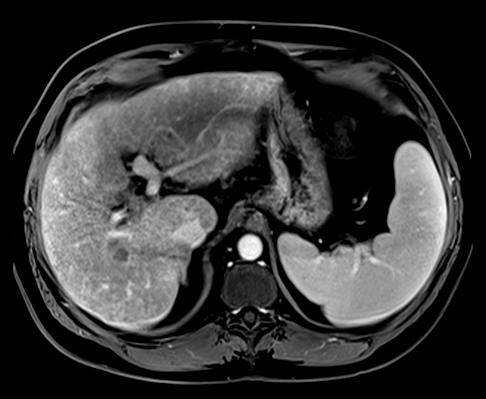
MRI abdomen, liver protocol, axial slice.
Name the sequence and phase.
Fat-suppressed T1, delayed phase.
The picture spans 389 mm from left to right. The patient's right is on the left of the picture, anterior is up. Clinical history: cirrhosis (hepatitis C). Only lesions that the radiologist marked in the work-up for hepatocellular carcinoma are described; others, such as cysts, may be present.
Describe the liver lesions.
This image shows a 29 mm nodule in segment VII. It is darker than the liver in the delayed phase (washout). The radiologist also recorded an enhancing capsule in the delayed phase.
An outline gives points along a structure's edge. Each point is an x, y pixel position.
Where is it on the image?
Outline of the nodule: (115, 237) (118, 237) (126, 242) (129, 248) (129, 262) (123, 265) (112, 260) (108, 253) (108, 240).